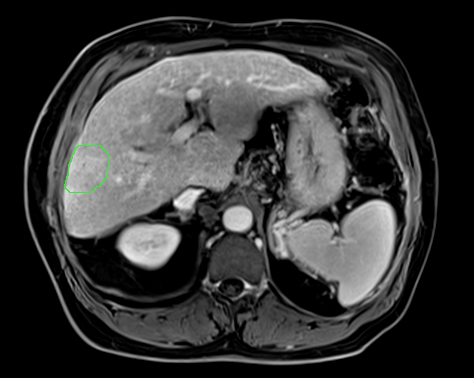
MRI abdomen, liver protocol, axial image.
Fat-suppressed T1, delayed phase.
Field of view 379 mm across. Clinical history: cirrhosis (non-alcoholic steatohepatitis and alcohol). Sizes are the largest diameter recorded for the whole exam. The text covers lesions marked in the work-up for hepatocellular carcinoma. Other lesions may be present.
There is a 63 mm lesion in segments 5, 6, 7 and 8. It does not wash out in the delayed phase and has no enhancing capsule. This slice passes off its center.
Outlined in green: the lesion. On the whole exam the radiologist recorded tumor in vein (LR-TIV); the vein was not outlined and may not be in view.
Biopsy showed hepatocellular carcinoma.